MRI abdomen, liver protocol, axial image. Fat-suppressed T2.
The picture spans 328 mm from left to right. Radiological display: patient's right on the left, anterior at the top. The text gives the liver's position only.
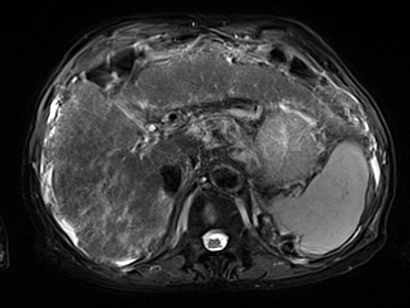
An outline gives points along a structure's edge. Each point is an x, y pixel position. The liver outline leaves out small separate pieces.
The outline of the liver runs through 185,60 216,60 228,66 257,66 266,72 275,73 290,84 296,84 307,90 322,104 333,110 343,122 304,101 269,101 264,98 246,97 244,95 207,98 180,106 167,107 141,126 132,141 132,151 143,153 166,140 176,137 188,140 195,146 187,173 180,174 180,168 177,165 161,168 158,173 158,189 172,202 169,207 169,218 158,235 137,252 131,254 100,252 80,238 80,232 57,199 51,164 51,145 59,111 65,99 78,86 85,86 101,102 108,102 132,90 143,73 161,69 175,61.